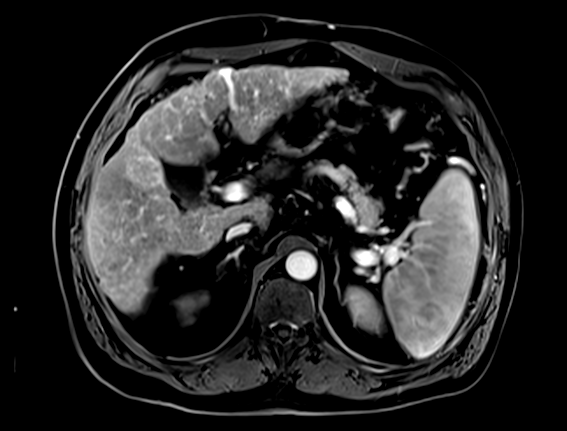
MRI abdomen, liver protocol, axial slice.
T1 fat-sat after contrast, portal venous phase.
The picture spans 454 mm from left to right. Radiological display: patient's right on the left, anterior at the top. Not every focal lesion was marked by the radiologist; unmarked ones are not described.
- Findings: There is a 48 mm observation in segment 5. It is brighter than the liver in the portal venous phase and is bordered by an enhancing capsule. It is cut away from its widest part here. Washout in the portal venous phase was recorded for this lesion but is not obvious on this image.
- Impression: On the whole exam it was read as LR-5, definitely HCC. Tissue diagnosis: well differentiated HCC.